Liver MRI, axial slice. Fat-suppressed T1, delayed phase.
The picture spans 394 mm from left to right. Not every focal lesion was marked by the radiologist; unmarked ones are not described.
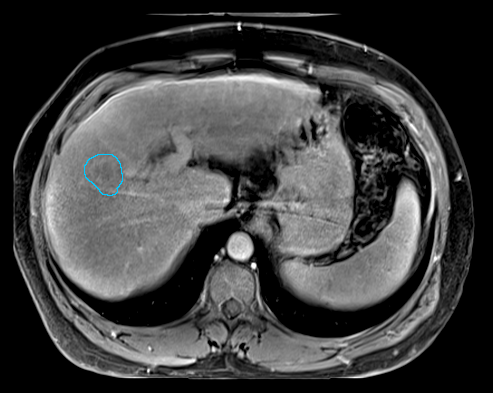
There is a segment 8 lesion. It is darker than the liver in the delayed phase (washout). An enhancing capsule in the delayed phase was recorded for this lesion.
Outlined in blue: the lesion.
On the whole exam it was read as LI-RADS LR-5. HCC by imaging criteria.